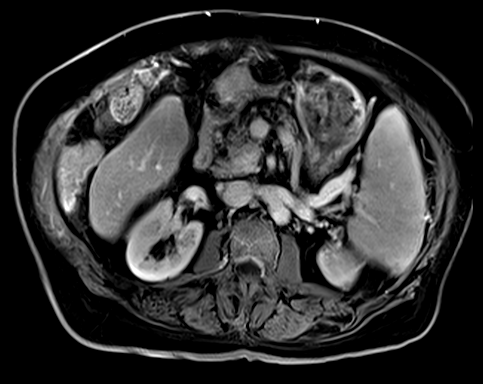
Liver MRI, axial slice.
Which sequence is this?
Fat-suppressed T1, portal venous phase.
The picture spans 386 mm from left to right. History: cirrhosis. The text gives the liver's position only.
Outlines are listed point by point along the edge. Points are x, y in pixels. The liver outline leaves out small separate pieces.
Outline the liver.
The outline of the liver runs through 165,99 173,99 178,101 180,104 181,114 187,129 187,143 178,157 172,175 159,187 148,192 128,212 123,220 120,232 117,235 110,235 97,227 92,219 92,191 98,170 107,157 128,142 136,134 136,132 160,107 161,103.